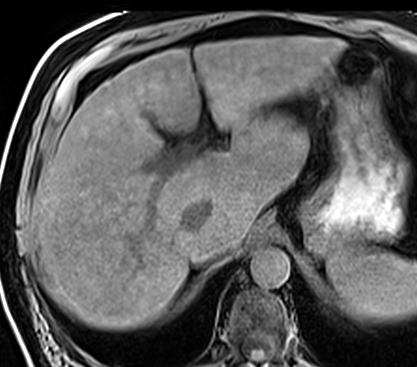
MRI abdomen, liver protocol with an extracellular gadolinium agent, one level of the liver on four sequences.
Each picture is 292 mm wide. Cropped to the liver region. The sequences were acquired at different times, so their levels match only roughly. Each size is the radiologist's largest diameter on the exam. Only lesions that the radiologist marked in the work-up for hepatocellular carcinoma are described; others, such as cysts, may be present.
Image 1: Pre-contrast T1 with fat suppression. The 28 mm segment 7 lesion cannot be told from the liver on pre-contrast T1.
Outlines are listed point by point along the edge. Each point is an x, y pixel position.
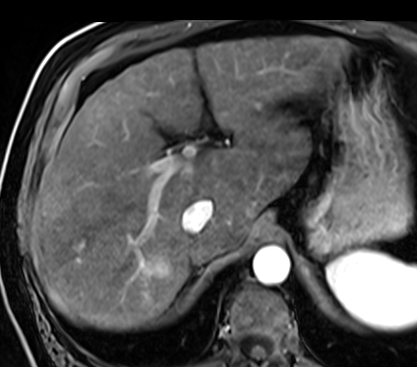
Image 2: T1 fat-sat after contrast, arterial phase. The 28 mm lesion in segment 7 is hyperenhancing in the arterial phase. Outline of the 28 mm lesion in segment 7: 156,255 161,255 169,267 170,270 167,277 149,274 145,271 146,263.
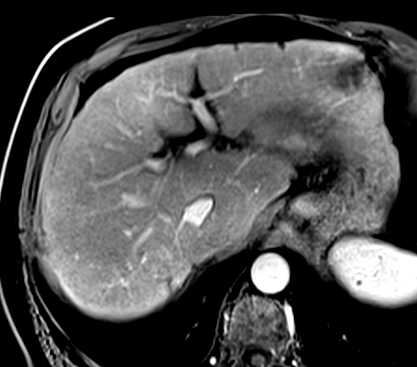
Image 3: Fat-suppressed T1, portal venous phase. The 28 mm lesion in segment 7 is partly darker than the liver in the portal venous phase (subtle washout) and shows no capsule. The outline of the 28 mm lesion in segment 7 runs through 152,244 159,244 163,250 162,262 158,267 149,267 144,263 146,252.
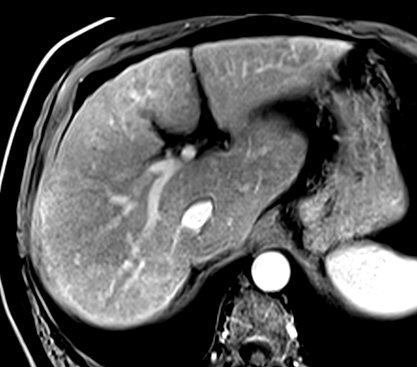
Image 4: Delayed phase T1 with fat suppression. The 28 mm lesion in segment 7 shows subtle washout in the delayed phase. Outline of the 28 mm lesion in segment 7: 159,252 165,253 171,261 171,274 169,277 162,280 159,280 155,272 148,267 148,259.
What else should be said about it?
It is cut away from its widest part on these views.
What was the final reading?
28 mm lesion in segment 7. Major features: arterial phase hyperenhancement and washout. LI-RADS LR-5. Biopsy showed well differentiated hepatocellular carcinoma. A further lesion of 12 mm in segment 7 is also in view (LR-3, presumed dysplastic nodule).